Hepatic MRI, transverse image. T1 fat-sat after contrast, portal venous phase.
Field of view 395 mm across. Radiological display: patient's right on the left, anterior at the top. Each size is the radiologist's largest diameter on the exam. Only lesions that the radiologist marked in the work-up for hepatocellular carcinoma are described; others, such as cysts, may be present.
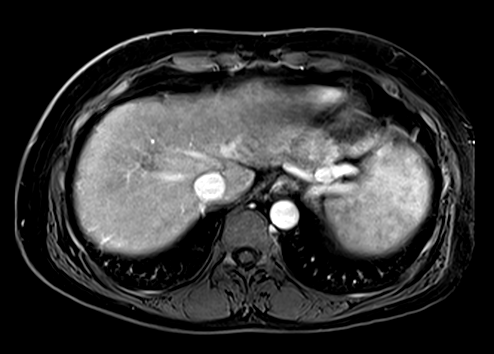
Reading: There is a 37 mm lesion in segment II. It is about isointense to the liver in the portal venous phase and shows no capsule. Washout in the portal venous phase was recorded for this lesion and is subtle at most on this image.
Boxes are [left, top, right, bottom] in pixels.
The lesion lies within [288, 133, 330, 168].
Impression: With all sequences, the radiologist's category is LR-5 (definitely HCC). HCC by imaging criteria.